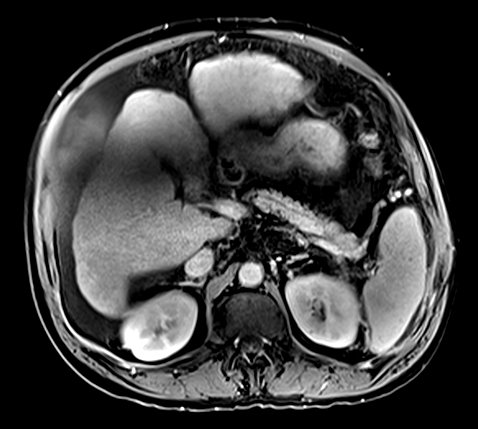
MRI abdomen, liver protocol, axial image.
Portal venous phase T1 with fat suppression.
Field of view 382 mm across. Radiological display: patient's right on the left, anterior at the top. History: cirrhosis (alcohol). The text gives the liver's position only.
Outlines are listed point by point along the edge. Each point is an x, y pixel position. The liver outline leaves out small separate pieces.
Liver outline: 137,94 160,94 171,97 185,109 186,115 203,144 203,151 198,160 189,168 178,162 173,155 157,151 154,153 154,160 168,179 170,185 169,202 176,202 179,207 188,209 206,224 221,221 224,224 224,229 221,232 207,234 187,254 168,264 145,264 131,268 124,275 122,282 121,304 118,309 111,311 96,303 89,296 84,286 79,262 79,248 77,246 77,224 84,201 105,162 128,104. Another part of it: 232,56 260,58 273,63 293,74 298,83 299,90 293,96 283,103 278,104 270,111 258,108 247,109 237,114 227,122 215,124 212,119 207,116 199,103 199,99 194,91 194,78 196,71 201,66 207,66.